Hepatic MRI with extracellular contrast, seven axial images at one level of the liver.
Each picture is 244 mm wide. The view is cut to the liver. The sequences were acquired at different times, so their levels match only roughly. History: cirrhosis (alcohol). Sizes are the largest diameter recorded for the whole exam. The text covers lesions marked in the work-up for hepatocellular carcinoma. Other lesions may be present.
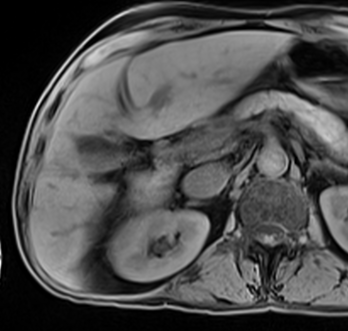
Image 1 of 7: Unenhanced T1 fat-sat.
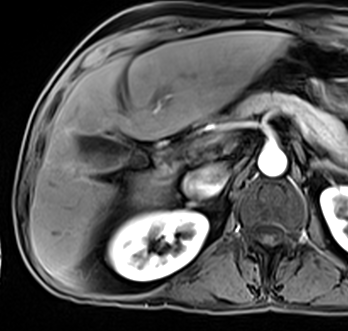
Image 2 of 7: Arterial phase T1 with fat suppression.
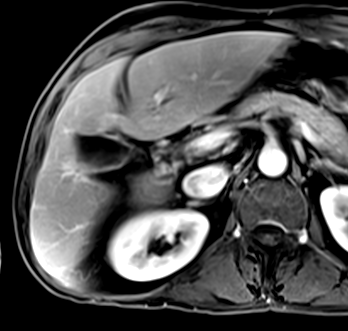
Image 3 of 7: Fat-suppressed T1, portal venous phase.
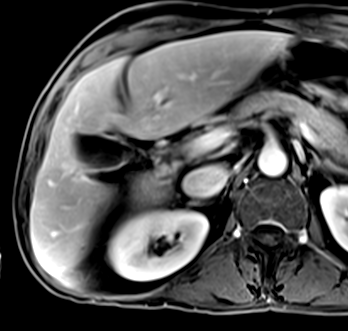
Image 4 of 7: Delayed phase T1 with fat suppression.
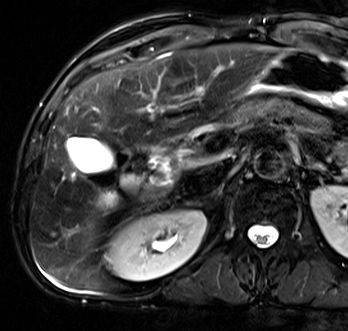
Image 5 of 7: Fat-suppressed T2.
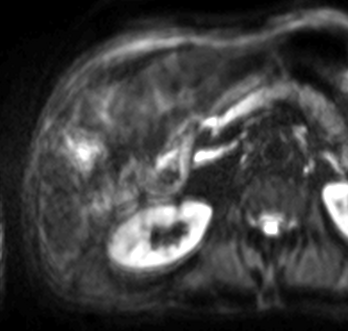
Image 6 of 7: Diffusion-weighted, high b-value (b = 800 s/mm²).
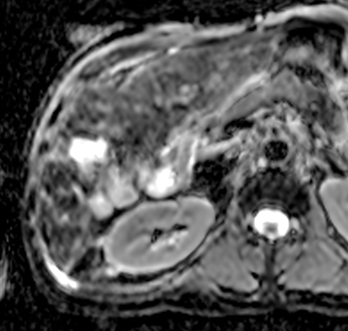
Image 7 of 7: Apparent diffusion coefficient map.
- Impression: No HCC was found on this exam.